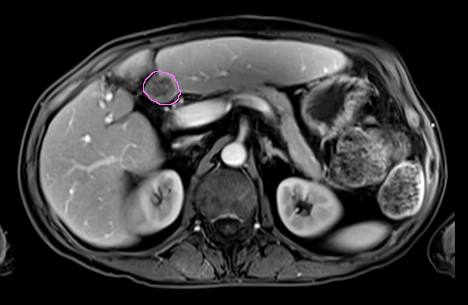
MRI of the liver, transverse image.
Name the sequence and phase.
T1 fat-sat after contrast, portal venous phase.
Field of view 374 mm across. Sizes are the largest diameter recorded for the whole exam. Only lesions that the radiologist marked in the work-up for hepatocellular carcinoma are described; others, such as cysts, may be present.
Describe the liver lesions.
This image shows a 26 mm lesion in segment III. It washes out in the portal venous phase. An enhancing capsule in the portal venous phase was recorded for this lesion.
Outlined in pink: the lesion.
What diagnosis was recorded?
Reading of the full exam: LR-5, definitely HCC. Tissue diagnosis: poorly differentiated HCC.